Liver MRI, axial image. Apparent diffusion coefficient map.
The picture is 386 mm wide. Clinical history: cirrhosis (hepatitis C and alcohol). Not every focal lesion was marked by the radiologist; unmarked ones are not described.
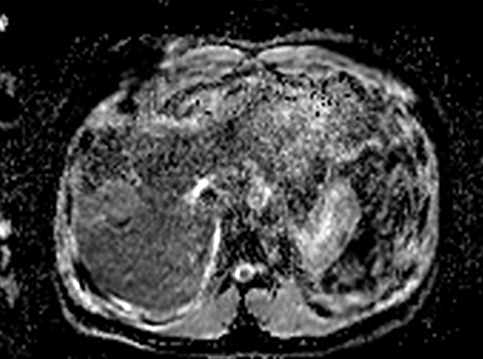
Description: There is a 37 mm lesion in segment 8. It is bright on the ADC map.